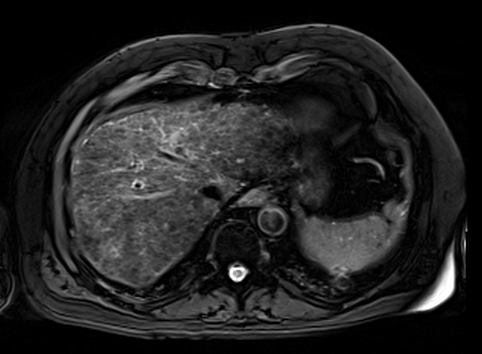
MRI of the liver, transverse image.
T2 with fat suppression.
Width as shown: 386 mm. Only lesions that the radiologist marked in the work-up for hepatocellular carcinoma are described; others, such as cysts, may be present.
{"findings": "1.2 cm lesion in segment 4. It is brighter than the liver on T2.", "impression": "On the whole exam it was read as LR-5, definitely HCC. HCC by imaging criteria."}